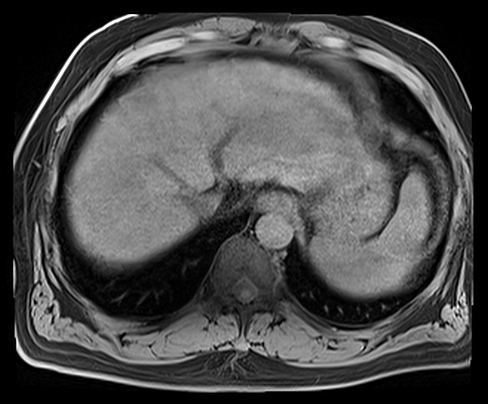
Hepatic MRI, transverse image.
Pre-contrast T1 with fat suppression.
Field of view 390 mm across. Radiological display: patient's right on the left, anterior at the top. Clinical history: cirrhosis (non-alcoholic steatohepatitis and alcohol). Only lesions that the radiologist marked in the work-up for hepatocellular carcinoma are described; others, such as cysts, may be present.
Description: 15 mm nodule in segment 8. It is mildly hyperintense on pre-contrast T1.